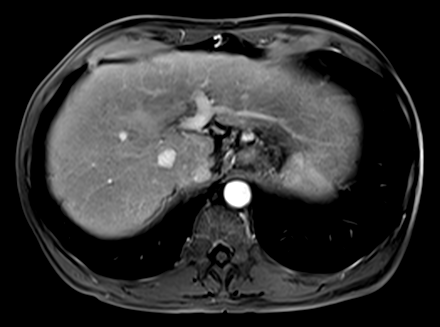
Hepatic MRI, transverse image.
T1 fat-sat after contrast, portal venous phase.
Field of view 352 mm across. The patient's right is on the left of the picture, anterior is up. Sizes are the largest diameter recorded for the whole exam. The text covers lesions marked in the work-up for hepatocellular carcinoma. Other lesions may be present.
{"findings": "There is a 17 mm segment I lesion. It remains hyperintense to the liver in the portal venous phase without washout."}